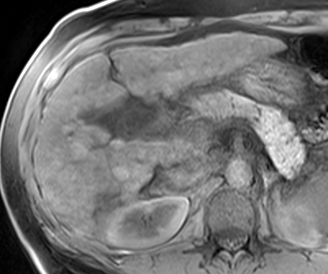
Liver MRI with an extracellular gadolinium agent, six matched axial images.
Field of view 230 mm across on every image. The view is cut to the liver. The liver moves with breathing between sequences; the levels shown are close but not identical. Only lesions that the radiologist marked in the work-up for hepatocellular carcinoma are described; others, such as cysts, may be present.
1. Pre-contrast T1 with fat suppression. A 16 mm segment V lesion is mildly hyperintense on pre-contrast T1.
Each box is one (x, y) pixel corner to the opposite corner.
The lesion lies within (71, 144) to (86, 158).
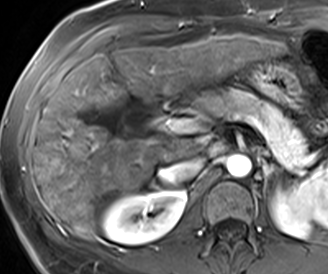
2. T1 fat-sat after contrast, arterial phase. The lesion is brighter than the liver in the arterial phase. Position of the lesion: (71, 144) to (88, 159).
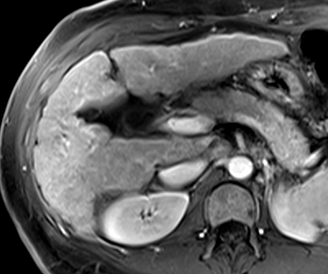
3. Fat-suppressed T1, portal venous phase. The lesion cannot be told from the liver in the portal venous phase.
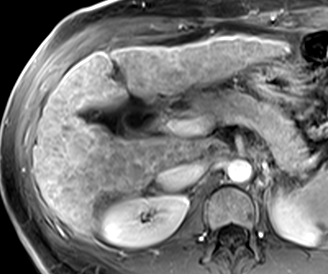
4. T1 fat-sat after contrast, delayed phase. The lesion is not visible in the delayed phase.
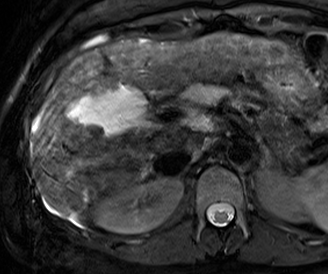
5. T2 with fat suppression. The lesion has no correlate on T2.
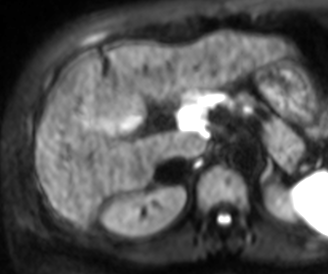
6. Diffusion-weighted, high b-value (b = 600 s/mm²). The lesion is not visible on high b-value diffusion.
Conclusion: 16 mm lesion in segment V. LR-3, intermediate probability of malignancy. The radiologist's working diagnosis was a dysplastic nodule.